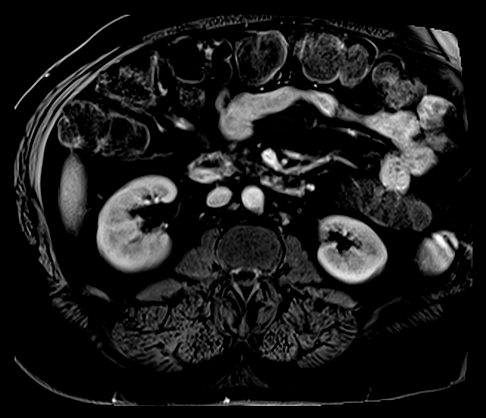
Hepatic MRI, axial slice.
Fat-suppressed T1, portal venous phase.
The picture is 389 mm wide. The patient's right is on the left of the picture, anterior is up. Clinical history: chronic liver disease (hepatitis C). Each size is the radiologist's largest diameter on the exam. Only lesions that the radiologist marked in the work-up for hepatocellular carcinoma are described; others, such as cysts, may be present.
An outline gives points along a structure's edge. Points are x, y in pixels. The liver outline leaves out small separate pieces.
The liver's border passes through 71,157 75,157 79,161 85,178 85,206 76,230 65,226 60,208 62,175 66,162.